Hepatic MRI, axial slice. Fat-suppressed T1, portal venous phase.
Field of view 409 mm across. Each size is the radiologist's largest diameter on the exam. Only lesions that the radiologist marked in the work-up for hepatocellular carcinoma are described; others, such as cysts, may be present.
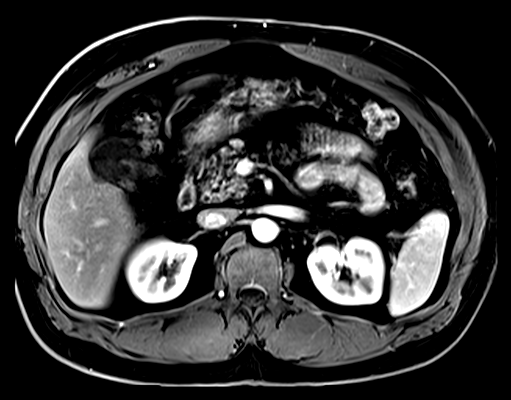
- Impression: This patient had no HCC. Chronic liver disease without cirrhosis.
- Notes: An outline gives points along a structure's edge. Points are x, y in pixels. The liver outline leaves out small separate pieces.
The outline of the liver runs through (91, 131) (93, 131) (94, 134) (92, 142) (86, 152) (87, 173) (95, 182) (105, 187) (112, 188) (125, 200) (128, 204) (134, 231) (136, 233) (136, 235) (122, 248) (117, 262) (117, 267) (114, 271) (114, 276) (112, 278) (112, 283) (109, 287) (109, 297) (100, 306) (89, 306) (77, 301) (62, 286) (56, 273) (54, 260) (52, 258) (49, 234) (46, 228) (48, 207) (51, 201) (51, 196) (54, 193) (57, 181) (65, 170) (68, 157) (80, 144) (82, 139).